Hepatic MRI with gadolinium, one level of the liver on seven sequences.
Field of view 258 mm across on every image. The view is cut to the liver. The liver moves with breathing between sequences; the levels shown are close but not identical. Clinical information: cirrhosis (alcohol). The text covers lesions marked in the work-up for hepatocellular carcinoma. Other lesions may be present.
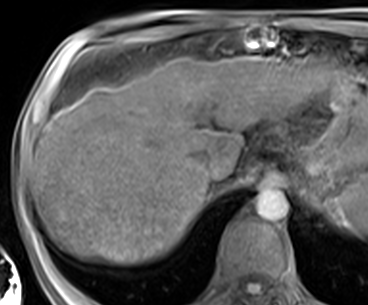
(1/7) Fat-suppressed T1 before contrast.
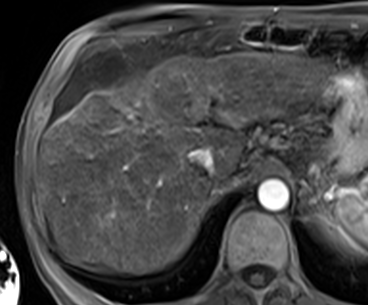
(2/7) Arterial phase T1 with fat suppression.
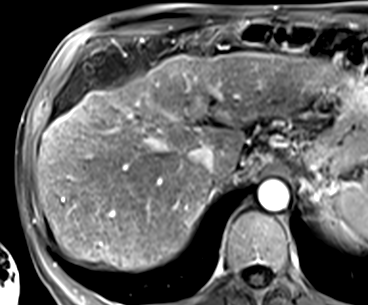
(3/7) Portal venous phase T1 with fat suppression.
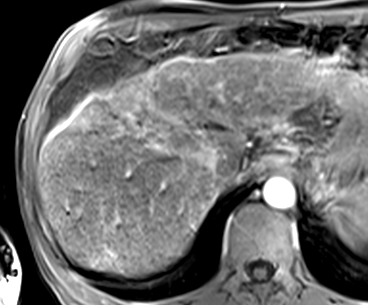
(4/7) Delayed phase T1 with fat suppression.
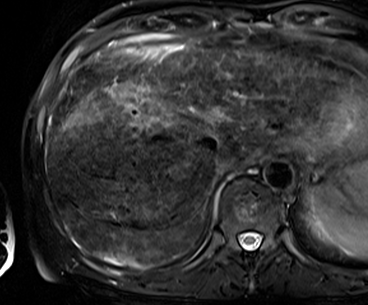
(5/7) Fat-suppressed T2.
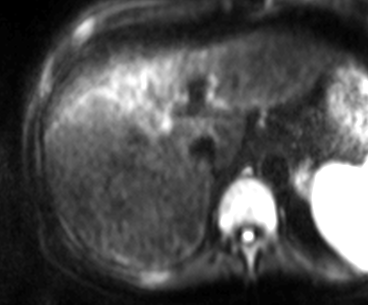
(6/7) Diffusion-weighted, high b-value (b = 600).
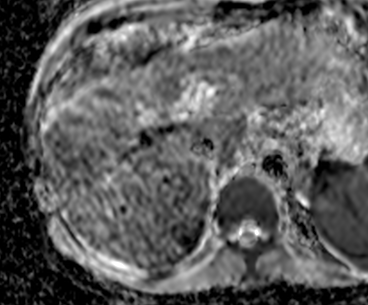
(7/7) Apparent diffusion coefficient map.
This patient had no HCC.